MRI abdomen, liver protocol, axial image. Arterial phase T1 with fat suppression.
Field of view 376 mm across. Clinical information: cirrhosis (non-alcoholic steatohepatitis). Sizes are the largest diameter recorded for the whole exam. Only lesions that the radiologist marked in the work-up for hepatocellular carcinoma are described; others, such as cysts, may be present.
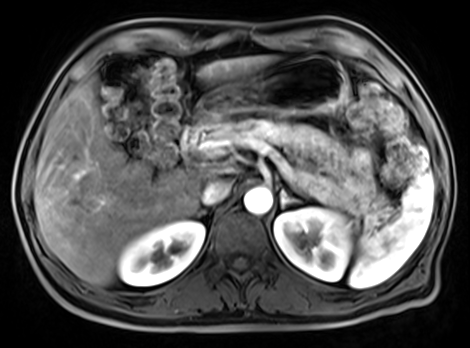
- Impression: No hepatocellular carcinoma was diagnosed in this patient.